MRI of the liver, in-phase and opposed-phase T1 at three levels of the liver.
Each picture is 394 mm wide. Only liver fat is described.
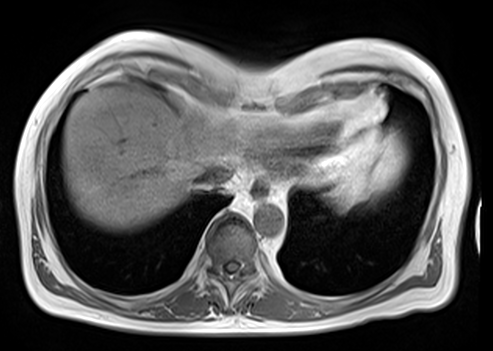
(1/6) T1 in-phase.
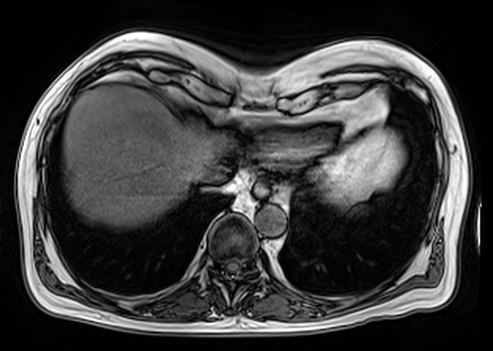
(2/6) T1 out-of-phase.
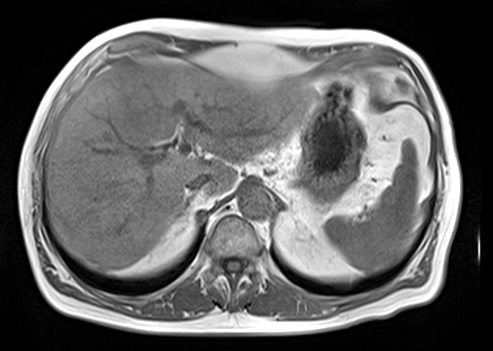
(3/6) In-phase T1.
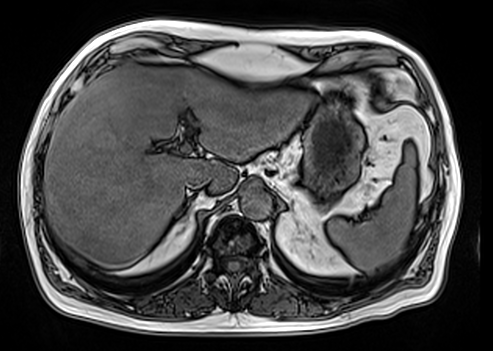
(4/6) Opposed-phase T1.
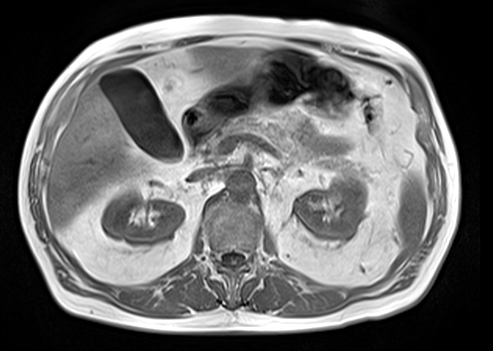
(5/6) In-phase T1.
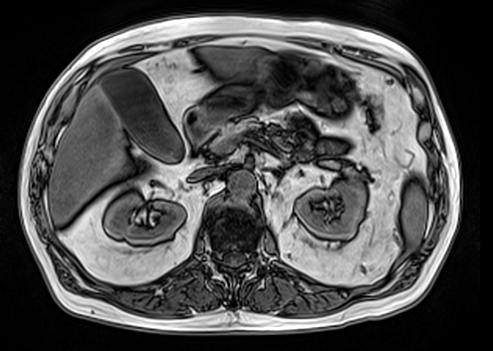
(6/6) Opposed-phase T1.
Findings: The liver loses signal on the opposed-phase images.
IMPRESSION: Hepatic steatosis, recorded as grade 2 of 3.